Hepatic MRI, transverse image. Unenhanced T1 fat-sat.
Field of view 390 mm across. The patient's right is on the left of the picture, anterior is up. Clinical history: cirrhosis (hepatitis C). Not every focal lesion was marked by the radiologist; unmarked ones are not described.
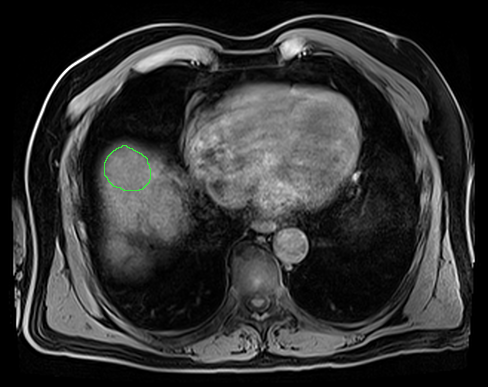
FINDINGS: 70 mm segment VIII observation. It is about isointense to the liver on pre-contrast T1. It is cut away from its widest part here.
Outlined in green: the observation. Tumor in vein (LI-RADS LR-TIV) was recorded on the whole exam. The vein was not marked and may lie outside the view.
Impression: Recorded diagnosis: HCC.